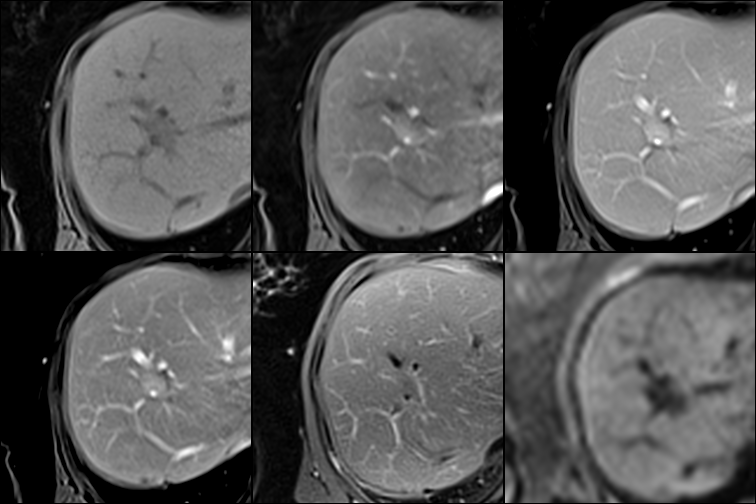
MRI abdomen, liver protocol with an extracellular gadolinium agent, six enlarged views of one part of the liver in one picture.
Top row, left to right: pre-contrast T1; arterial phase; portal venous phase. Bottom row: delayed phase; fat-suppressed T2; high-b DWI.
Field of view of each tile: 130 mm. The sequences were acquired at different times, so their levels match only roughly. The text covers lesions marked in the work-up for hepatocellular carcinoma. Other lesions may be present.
Summary: This patient had no HCC. Chronic liver disease without cirrhosis.